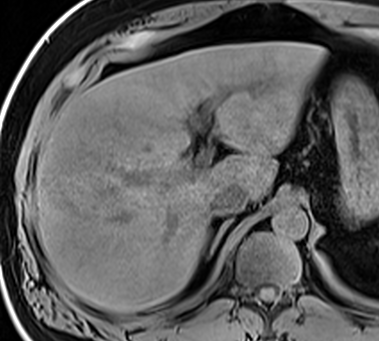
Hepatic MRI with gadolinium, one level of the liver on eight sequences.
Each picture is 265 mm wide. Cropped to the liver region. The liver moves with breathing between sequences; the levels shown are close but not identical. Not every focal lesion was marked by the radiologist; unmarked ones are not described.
1. Pre-contrast T1 with fat suppression.
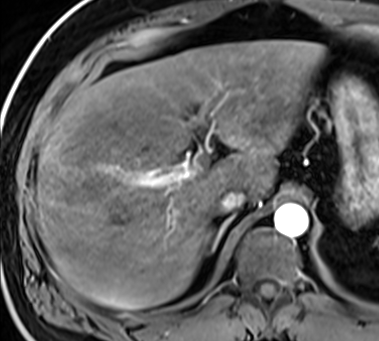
2. Fat-suppressed T1, arterial phase.
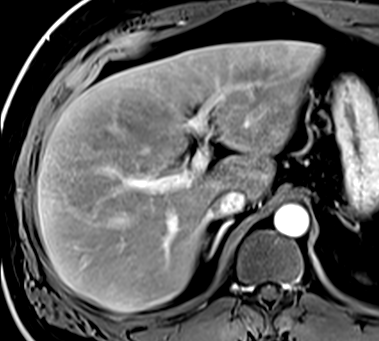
3. Fat-suppressed T1, portal venous phase.
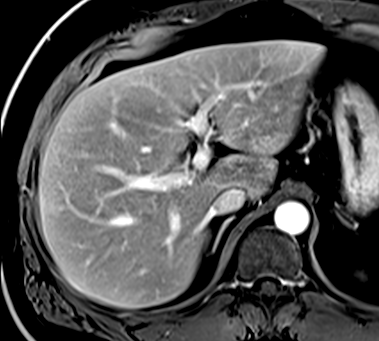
4. Fat-suppressed T1, delayed phase.
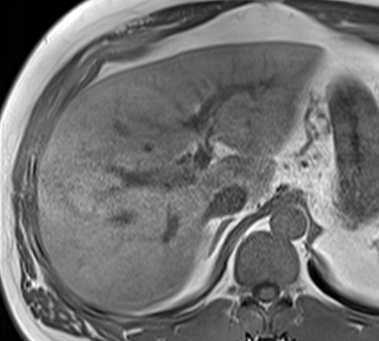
5. T1 in-phase.
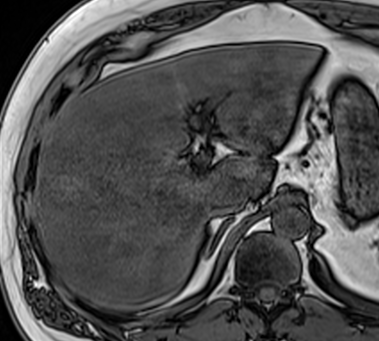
6. Opposed-phase T1.
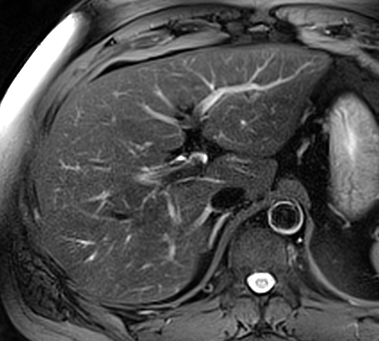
7. T2 with fat suppression.
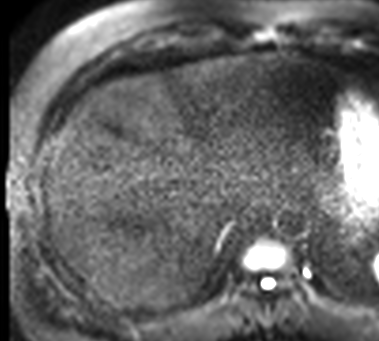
8. DWI at high b-value (b = 800).
Impression: No hepatocellular carcinoma was diagnosed in this patient. No cirrhosis was recorded.